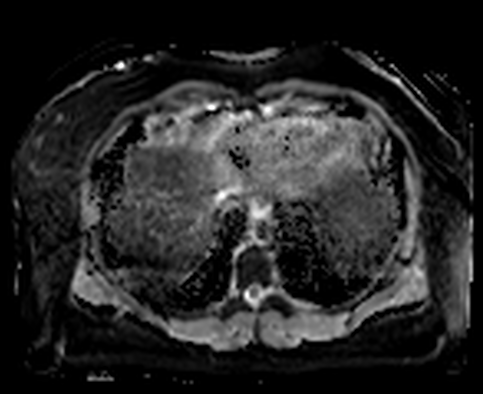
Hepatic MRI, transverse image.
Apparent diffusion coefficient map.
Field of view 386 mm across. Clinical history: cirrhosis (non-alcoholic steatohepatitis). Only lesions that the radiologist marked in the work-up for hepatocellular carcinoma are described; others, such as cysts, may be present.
{"impression": "No hepatocellular carcinoma was diagnosed in this patient."}